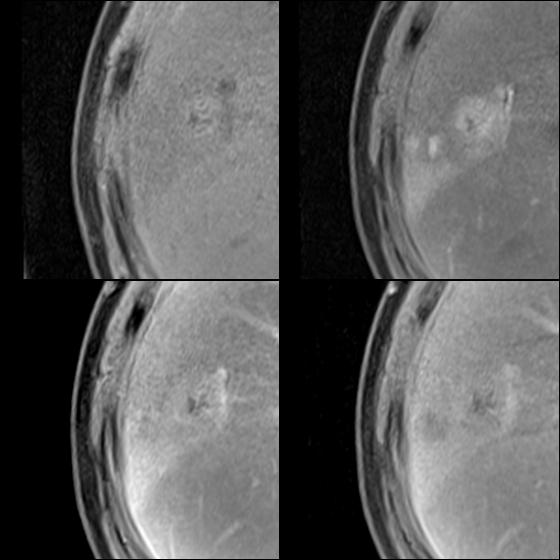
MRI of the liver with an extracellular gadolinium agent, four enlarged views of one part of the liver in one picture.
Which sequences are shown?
Top row, left to right: pre-contrast T1; arterial phase. Bottom row: portal venous phase; delayed phase.
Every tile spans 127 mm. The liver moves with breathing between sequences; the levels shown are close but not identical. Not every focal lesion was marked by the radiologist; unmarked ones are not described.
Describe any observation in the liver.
This image shows a lesion of 21 mm in segment VIII. It is about isointense to the liver on pre-contrast T1. It is brighter than the liver in the arterial phase. It is partly darker than the liver in the portal venous phase (subtle washout). It washes out in the delayed phase. The radiologist also recorded an enhancing capsule.
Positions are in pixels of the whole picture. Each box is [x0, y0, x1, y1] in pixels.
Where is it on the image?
Position of the 21 mm lesion in segment VIII on the pre-contrast T1 tile: [132, 130, 167, 163].
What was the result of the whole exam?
21 mm lesion in segment VIII. LI-RADS LR-5. HCC by imaging criteria. A further 37 mm lesion in segment VIII is also in view (LR-5, biopsy-proven HCC).